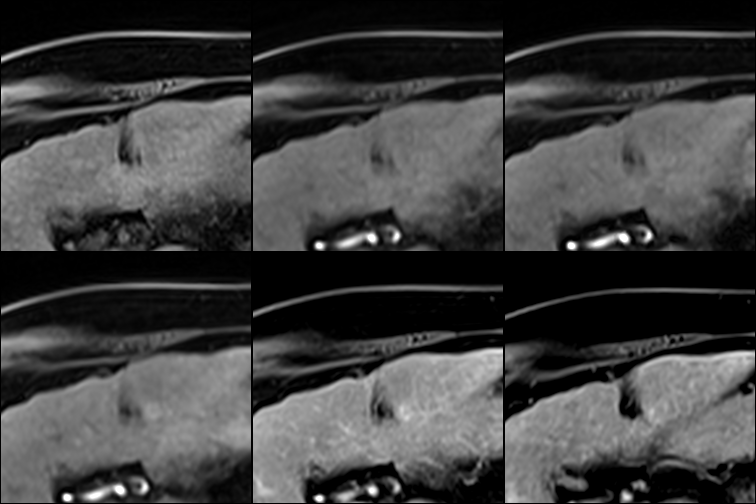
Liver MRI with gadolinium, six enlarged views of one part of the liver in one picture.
Tiles from left to right. Upper row: pre-contrast T1; arterial phase, first of three in one breath-hold; arterial phase, second of three in one breath-hold. Lower row: third of three arterial acquisitions; portal venous phase; delayed phase.
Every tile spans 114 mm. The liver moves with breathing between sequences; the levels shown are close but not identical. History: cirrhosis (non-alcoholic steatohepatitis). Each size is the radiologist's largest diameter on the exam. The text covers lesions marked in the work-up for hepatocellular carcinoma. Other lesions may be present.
Description: This image shows a 10 mm lesion in segment III. It has low signal on pre-contrast T1. It shows arterial phase hyperenhancement. It is brighter than the liver in the portal venous phase. It is about isointense to the liver in the delayed phase and has an enhancing capsule. The radiologist also recorded washout, which is at most subtle on these views.
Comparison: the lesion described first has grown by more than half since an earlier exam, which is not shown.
Conclusion: 10 mm lesion in segment III. LI-RADS LR-5. Diagnosed as hepatocellular carcinoma on imaging.